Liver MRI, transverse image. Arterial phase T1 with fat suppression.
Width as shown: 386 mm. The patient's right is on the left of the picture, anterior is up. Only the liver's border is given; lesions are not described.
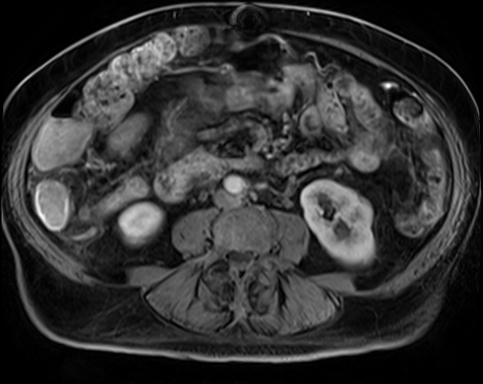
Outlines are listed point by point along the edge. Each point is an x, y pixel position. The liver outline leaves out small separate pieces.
The liver's border passes through 137,116 143,120 134,135 120,148 113,147 111,139 115,130.